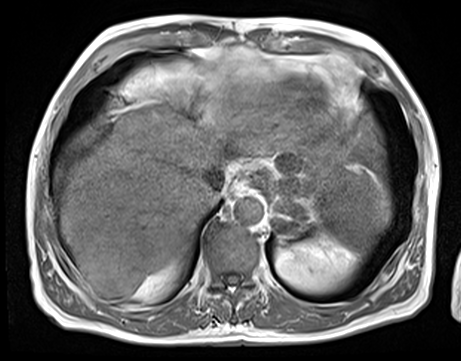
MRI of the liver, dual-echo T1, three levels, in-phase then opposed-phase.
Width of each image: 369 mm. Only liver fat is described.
(1/6) In-phase T1.
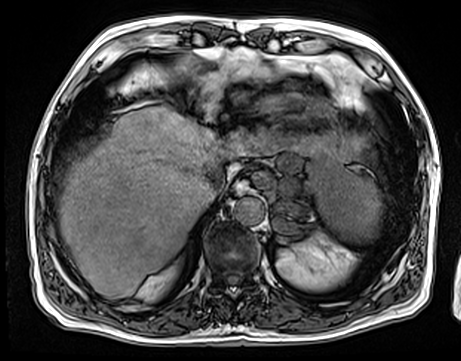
(2/6) T1 out-of-phase.
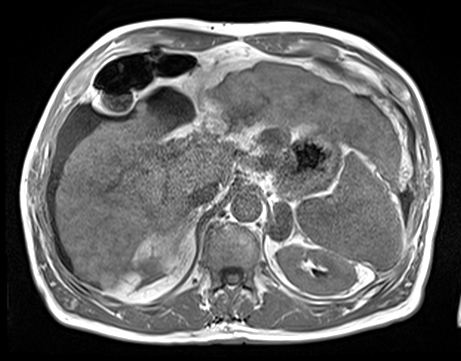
(3/6) In-phase T1.
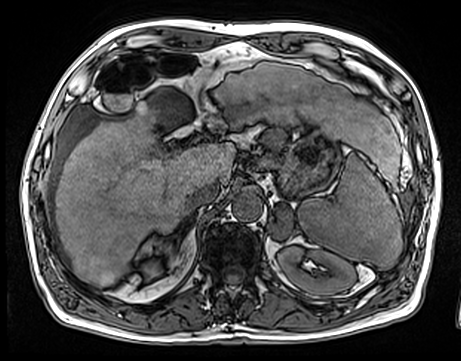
(4/6) T1 out-of-phase.
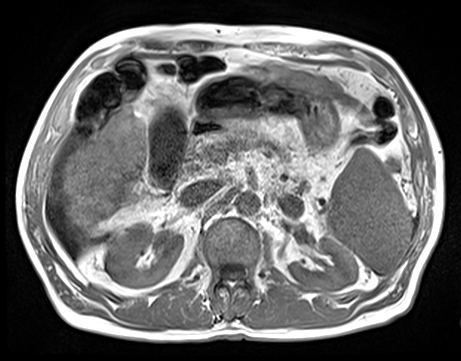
(5/6) In-phase T1.
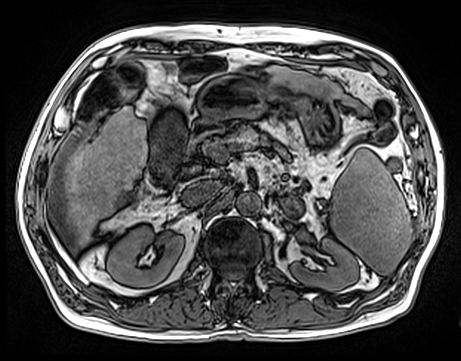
(6/6) T1 out-of-phase.
The liver keeps its signal on the opposed-phase images. No steatosis.